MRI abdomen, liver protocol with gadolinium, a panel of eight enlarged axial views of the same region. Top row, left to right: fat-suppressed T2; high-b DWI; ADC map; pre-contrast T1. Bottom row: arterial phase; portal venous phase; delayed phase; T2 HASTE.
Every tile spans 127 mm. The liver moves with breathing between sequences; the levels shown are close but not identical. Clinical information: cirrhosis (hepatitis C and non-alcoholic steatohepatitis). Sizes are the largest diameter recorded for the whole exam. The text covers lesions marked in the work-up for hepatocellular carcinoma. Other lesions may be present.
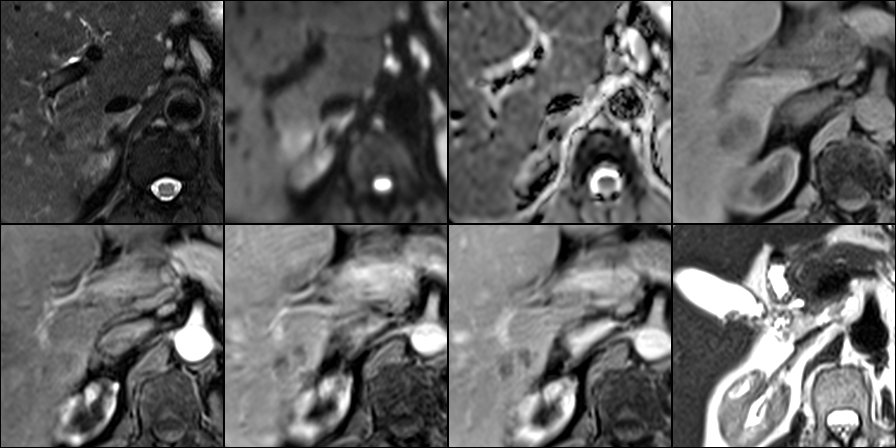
Description: There is an observation of 30 mm in segment 7. It is slightly brighter than the liver on T2. It is hyperintense on high b-value diffusion. It has low signal on pre-contrast T1. It shows arterial phase hyperenhancement. It washes out in the portal venous phase. It is darker than the liver in the delayed phase (washout). It is not visible on the ADC map.
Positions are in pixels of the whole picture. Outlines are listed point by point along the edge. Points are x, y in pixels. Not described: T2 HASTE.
Outline of the observation on the arterial phase tile: 64,340 84,340 87,347 87,362 84,372 72,384 62,384 54,373 54,350.
Impression: 30 mm observation in segment 7. Also recorded: fat in the lesion. LR-5 (definitely HCC). Biopsy showed well differentiated hepatocellular carcinoma.